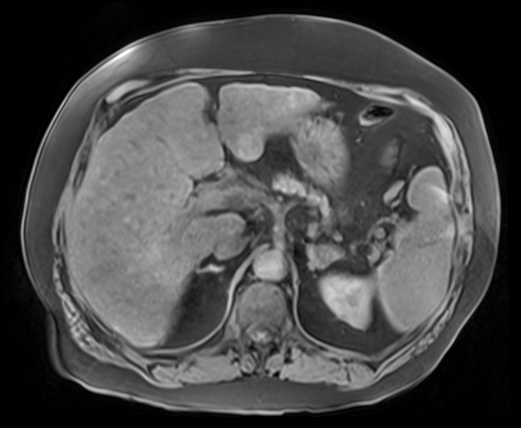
Liver MRI, transverse image.
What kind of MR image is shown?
Pre-contrast T1 with fat suppression.
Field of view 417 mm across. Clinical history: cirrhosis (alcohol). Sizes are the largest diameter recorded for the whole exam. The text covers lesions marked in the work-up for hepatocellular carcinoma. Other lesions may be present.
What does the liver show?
There is a segment 6 nodule. It is brighter than the liver on pre-contrast T1. There is a nodule of 25 mm in segment 3. It is brighter than the liver on pre-contrast T1.
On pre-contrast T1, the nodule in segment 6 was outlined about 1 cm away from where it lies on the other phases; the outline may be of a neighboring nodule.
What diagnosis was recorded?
Whole exam. The nodule in segment 3: LR-5, HCC by imaging.